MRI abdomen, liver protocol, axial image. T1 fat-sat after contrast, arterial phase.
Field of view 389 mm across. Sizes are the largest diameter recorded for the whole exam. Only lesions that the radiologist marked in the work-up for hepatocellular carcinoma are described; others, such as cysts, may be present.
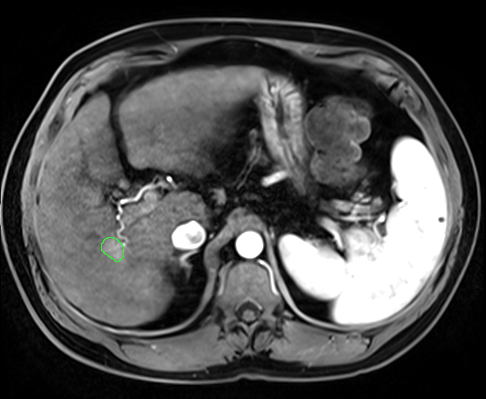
- Findings: A 29 mm lesion in segment 7 is seen. It enhances more than the liver in the arterial phase. It is cut away from its widest part here.
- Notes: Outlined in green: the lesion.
- Impression: On the whole exam it was read as LI-RADS category LR-5 (definitely HCC). Diagnosed as hepatocellular carcinoma on imaging.